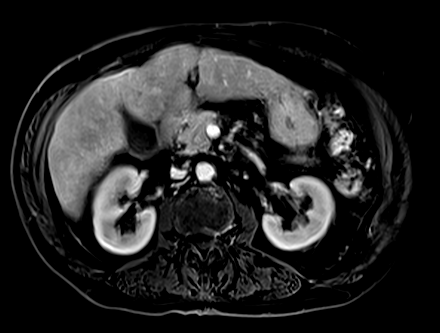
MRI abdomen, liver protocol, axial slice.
Portal venous phase T1 with fat suppression.
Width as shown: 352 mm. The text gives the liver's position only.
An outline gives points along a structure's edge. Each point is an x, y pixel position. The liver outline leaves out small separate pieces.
Liver outline: 180,48 188,48 199,53 205,51 218,56 234,57 265,72 275,74 287,83 283,86 273,86 263,91 245,95 211,98 206,101 196,98 180,105 169,104 155,119 144,119 123,110 120,113 120,145 116,150 110,151 101,165 89,175 88,185 82,195 80,208 72,215 63,206 53,172 52,149 54,137 65,112 81,96 98,84 144,68 164,53.